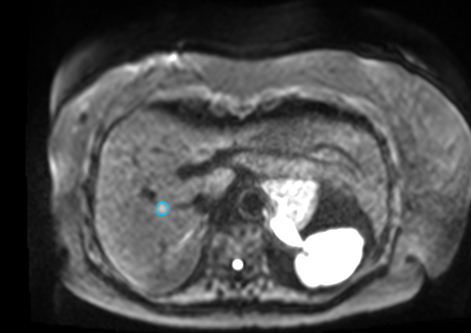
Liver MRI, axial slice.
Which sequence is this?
DWI at high b-value (b = 800 s/mm²).
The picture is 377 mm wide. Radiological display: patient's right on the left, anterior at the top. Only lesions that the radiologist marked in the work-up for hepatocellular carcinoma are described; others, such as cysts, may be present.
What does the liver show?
There is a 16 mm segment 8 lesion. It has high signal on high b-value diffusion. It is cut away from its widest part here.
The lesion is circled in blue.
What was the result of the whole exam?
Recorded as hepatocellular carcinoma.